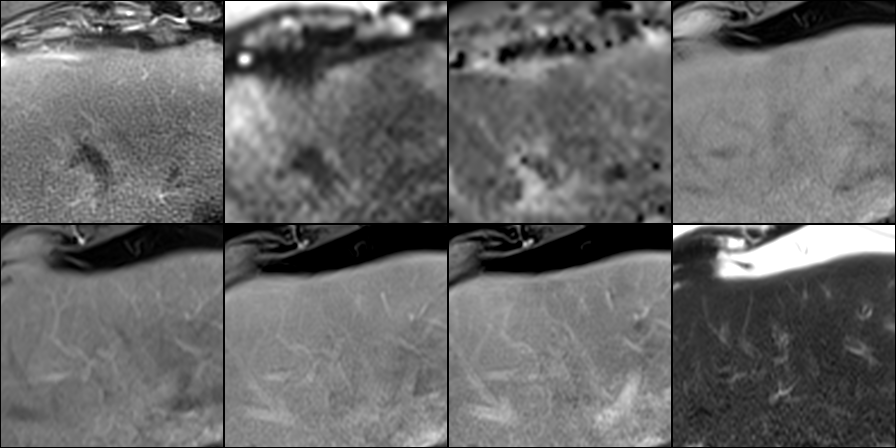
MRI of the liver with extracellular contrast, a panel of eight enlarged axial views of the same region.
Tiles from left to right. Upper row: fat-suppressed T2; high-b DWI; ADC map; pre-contrast T1. Lower row: arterial phase; portal venous phase; delayed phase; T2 HASTE.
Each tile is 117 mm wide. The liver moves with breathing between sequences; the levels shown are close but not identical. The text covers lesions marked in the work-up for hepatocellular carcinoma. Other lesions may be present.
IMPRESSION: No HCC was found on this exam. Known cirrhosis.